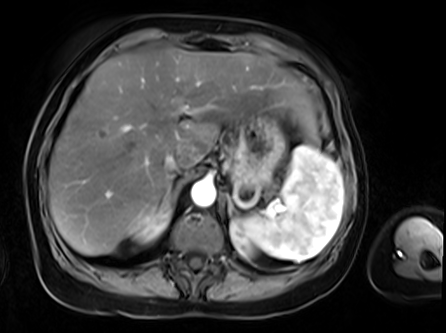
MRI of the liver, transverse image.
T1 fat-sat after contrast, arterial phase.
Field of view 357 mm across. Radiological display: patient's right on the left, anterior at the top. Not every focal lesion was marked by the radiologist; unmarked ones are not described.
Description: There is a 12 mm lesion in segment 8. It enhances at its periphery in the arterial phase.
Impression: Reading of the full exam: LI-RADS category LR-4 (probably HCC). Biopsy: moderately differentiated hepatocellular carcinoma.